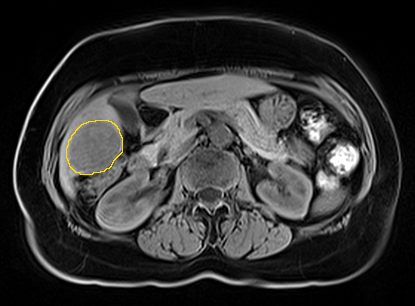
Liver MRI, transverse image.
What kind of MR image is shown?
Fat-suppressed T1 before contrast.
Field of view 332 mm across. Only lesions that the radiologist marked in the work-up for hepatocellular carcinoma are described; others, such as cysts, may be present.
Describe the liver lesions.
An observation of 47 mm in segment 5 is seen. It has low signal on pre-contrast T1.
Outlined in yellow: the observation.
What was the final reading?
On the whole exam it was read as LI-RADS category LR-5 (definitely HCC). Tissue diagnosis: well differentiated HCC.